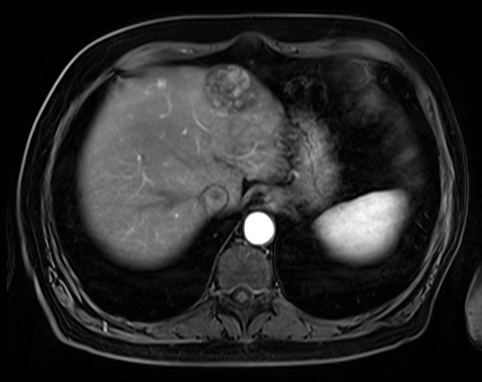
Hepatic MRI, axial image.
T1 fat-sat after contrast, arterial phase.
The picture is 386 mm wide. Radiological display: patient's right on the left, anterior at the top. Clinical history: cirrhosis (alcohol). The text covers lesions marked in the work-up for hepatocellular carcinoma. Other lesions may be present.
Reading: Observation of 6.2 cm in segments 2 and 3. It is darker than the liver in the arterial phase. Arterial phase hyperenhancement was recorded for this lesion but is not obvious on this image.